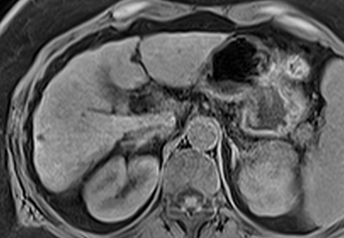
MRI abdomen, liver protocol with gadolinium, eleven axial images at one level of the liver.
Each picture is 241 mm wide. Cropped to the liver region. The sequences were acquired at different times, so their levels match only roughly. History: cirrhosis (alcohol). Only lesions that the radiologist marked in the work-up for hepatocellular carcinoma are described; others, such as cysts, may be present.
Image 1 of 11: Fat-suppressed T1 before contrast. The 13 mm segment 5 lesion cannot be told from the liver on pre-contrast T1.
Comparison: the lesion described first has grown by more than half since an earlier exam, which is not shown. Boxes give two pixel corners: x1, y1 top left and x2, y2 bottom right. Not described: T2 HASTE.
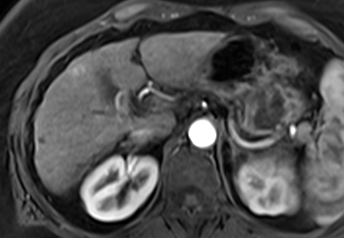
Image 2 of 11: First of three arterial acquisitions.
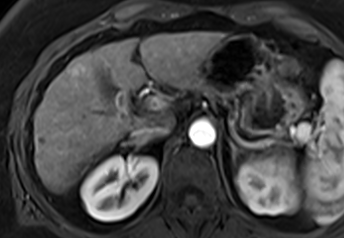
Image 3 of 11: Second of three arterial acquisitions.
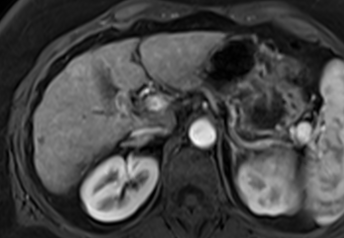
Image 4 of 11: Third of three arterial acquisitions. The lesion is hyperenhancing in the arterial phase. Bounding box of the lesion: x1=73 y1=65 x2=83 y2=74.
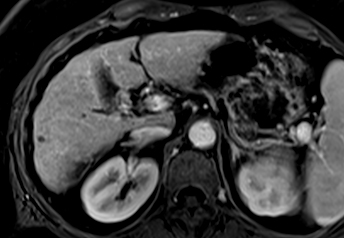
Image 5 of 11: Fat-suppressed T1, portal venous phase. The lesion has no correlate in the portal venous phase.
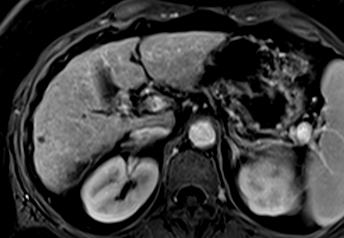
Image 6 of 11: Delayed phase T1 with fat suppression. The lesion cannot be told from the liver in the delayed phase.
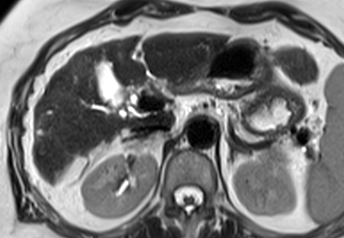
Image 7 of 11: T2 HASTE.
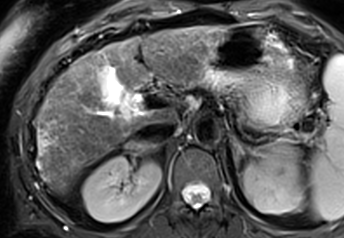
Image 8 of 11: T2 with fat suppression. The lesion is mildly hyperintense on T2. Position of the lesion: x1=69 y1=66 x2=84 y2=75.
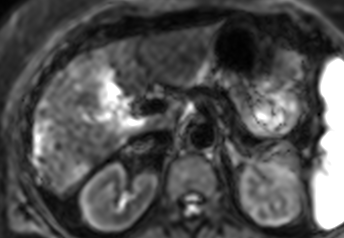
Image 9 of 11: DWI at low b-value (b = 50 s/mm²). Position of the lesion: x1=71 y1=65 x2=84 y2=76.
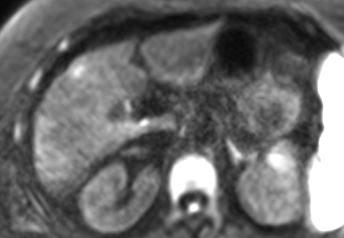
Image 10 of 11: Diffusion-weighted, high b-value (b = 800 s/mm²). The lesion is hyperintense on high b-value diffusion. Position of the lesion: x1=71 y1=65 x2=84 y2=76.
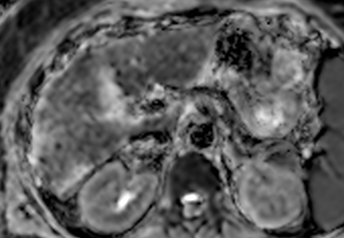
Image 11 of 11: Apparent diffusion coefficient map. The lesion is dark on the ADC map. Position of the lesion: x1=75 y1=67 x2=88 y2=76.
FINDINGS: The lesion's high signal on diffusion with a low ADC indicates restricted diffusion.
Impression: 13 mm segment 5 lesion. LR-4, probably HCC. The major features alone would give LR-5; the radiologist chose one step lower. Tissue diagnosis: well differentiated HCC.